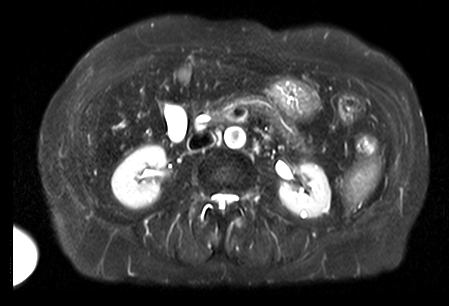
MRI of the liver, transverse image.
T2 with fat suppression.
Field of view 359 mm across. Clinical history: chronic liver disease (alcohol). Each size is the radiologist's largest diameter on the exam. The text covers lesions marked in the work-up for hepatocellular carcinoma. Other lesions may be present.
{"findings": "14 mm lesion in segment IV. It is hyperintense on T2.",
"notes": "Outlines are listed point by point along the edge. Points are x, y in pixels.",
"position": "The outline of the lesion runs through 182,68 186,68 188,71 188,76 185,80 180,80 179,78 179,71.", "impression": "With all sequences, the radiologist's category is LI-RADS category LR-5 (definitely HCC). Biopsy showed well differentiated hepatocellular carcinoma."}